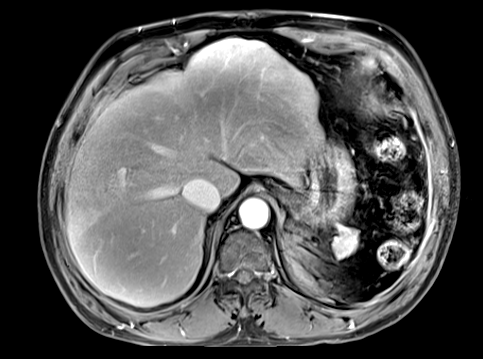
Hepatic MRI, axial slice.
T1 fat-sat after contrast, portal venous phase.
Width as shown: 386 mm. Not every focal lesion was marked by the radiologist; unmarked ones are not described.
- Findings: This image shows a lesion of 21 mm in segment 8. It washes out in the portal venous phase. The radiologist also recorded an enhancing capsule in the portal venous phase.
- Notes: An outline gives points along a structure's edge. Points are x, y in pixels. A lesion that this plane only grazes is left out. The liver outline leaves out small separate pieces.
- Position: Outline of the lesion: (79, 190) (86, 191) (88, 193) (93, 200) (92, 205) (87, 208) (81, 208) (78, 206) (75, 201) (75, 194).
The outline of the liver runs through (231, 44) (259, 46) (278, 58) (309, 84) (313, 92) (312, 115) (309, 124) (308, 138) (301, 154) (297, 170) (291, 178) (287, 178) (273, 172) (246, 171) (229, 159) (218, 154) (210, 153) (208, 155) (211, 160) (216, 165) (232, 174) (236, 178) (236, 181) (227, 192) (223, 192) (209, 177) (205, 175) (192, 174) (188, 176) (178, 188) (177, 198) (182, 204) (186, 208) (196, 211) (202, 216) (198, 263) (185, 287) (163, 301) (146, 304) (136, 303) (107, 292) (94, 280) (82, 263) (73, 241) (70, 226) (70, 205) (73, 185) (78, 164) (84, 150) (113, 108) (150, 89) (169, 84) (182, 87) (186, 83) (196, 63) (204, 54) (216, 47).